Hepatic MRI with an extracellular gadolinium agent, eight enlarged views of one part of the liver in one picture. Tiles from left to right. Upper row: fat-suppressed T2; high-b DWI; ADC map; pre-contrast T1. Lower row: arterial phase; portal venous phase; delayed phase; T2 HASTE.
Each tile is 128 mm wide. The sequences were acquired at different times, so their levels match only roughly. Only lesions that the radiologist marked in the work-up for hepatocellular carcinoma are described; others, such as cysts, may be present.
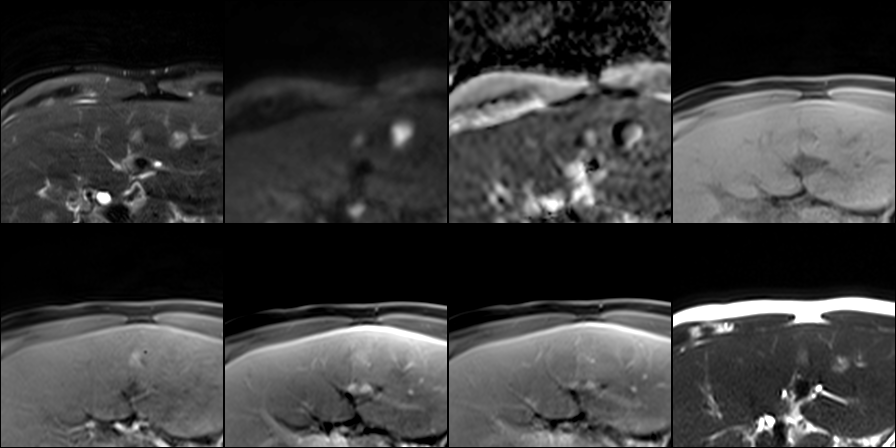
Findings: This image shows an observation of 1.2 cm in segment II. It has high signal on T2. It is brighter than the liver on high b-value diffusion. It is visible on the ADC map. It is hypointense on pre-contrast T1. It enhances more than the liver in the arterial phase. It is brighter than the liver in the portal venous phase and has no enhancing capsule. It is about isointense to the liver in the delayed phase. The radiologist also recorded washout, which is at most subtle on these views.
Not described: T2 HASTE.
Summary: Observation of 1.2 cm in segment II. Major features: arterial phase hyperenhancement and washout. LI-RADS category LR-5 (definitely HCC). HCC by imaging criteria. Another marked finding is an observation of 1.8 cm in segment II (LR-5, HCC by imaging). Another marked finding is a 1.4 cm segment V observation (LR-5, HCC by imaging).